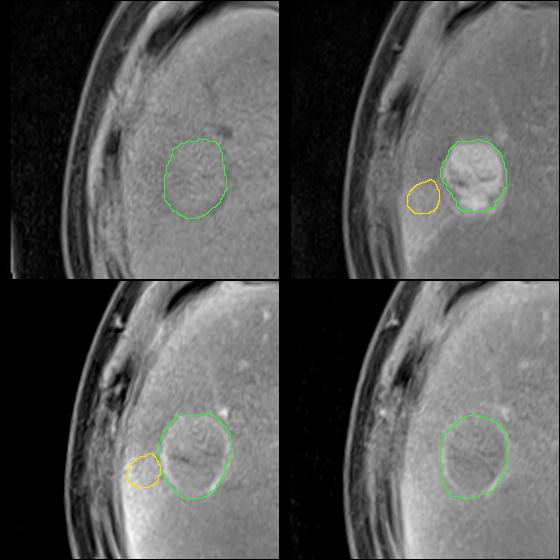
MRI of the liver with extracellular contrast, four enlarged views of one part of the liver in one picture.
Top row, left to right: pre-contrast T1; arterial phase. Bottom row: portal venous phase; delayed phase.
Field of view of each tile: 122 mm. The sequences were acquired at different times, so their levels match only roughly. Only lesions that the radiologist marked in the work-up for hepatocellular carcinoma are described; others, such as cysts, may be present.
There is a 37 mm segment 8 mass. It has nearly the same signal as the liver on pre-contrast T1. It enhances more than the liver in the arterial phase. It has nearly the same signal as the liver in the portal venous phase and is bordered by an enhancing capsule. It shows washout in the delayed phase.
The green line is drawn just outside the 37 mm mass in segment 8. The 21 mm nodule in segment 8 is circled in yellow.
LI-RADS category LR-5 (definitely HCC). Tissue diagnosis: moderately differentiated HCC. Another marked finding is a 21 mm nodule in segment 8 (LR-5, HCC by imaging).